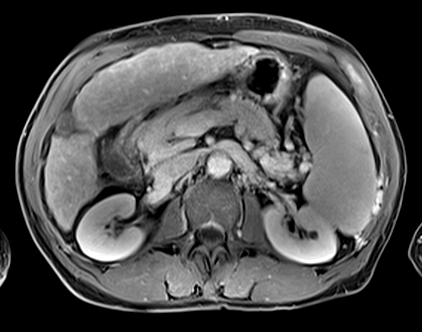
Liver MRI, axial image.
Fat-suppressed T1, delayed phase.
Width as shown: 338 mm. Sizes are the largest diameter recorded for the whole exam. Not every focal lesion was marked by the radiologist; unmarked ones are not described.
{"findings": "There is a 29 mm segment 5 observation. It has nearly the same signal as the liver in the delayed phase. An enhancing capsule in the delayed phase was recorded for this lesion. Washout in the delayed phase was recorded for this lesion and is subtle at most on this image.",
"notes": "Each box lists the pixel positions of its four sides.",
"position": "Bounding box of the observation: left=66, top=135, right=91, bottom=156.", "impression": "Reading of the full exam: LI-RADS LR-5. Biopsy: well differentiated hepatocellular carcinoma."}